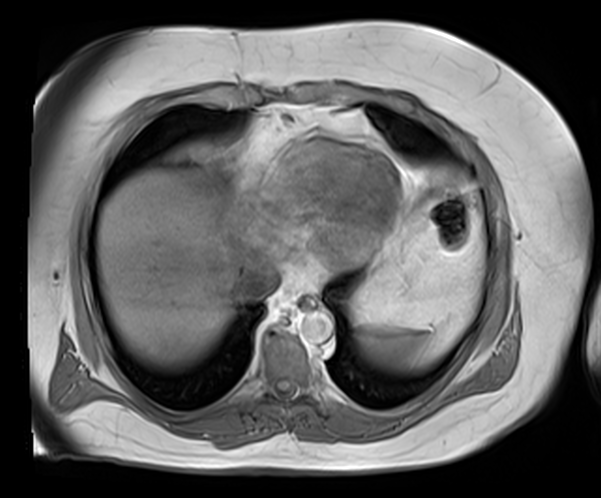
Hepatic MRI with an extracellular gadolinium agent, one level of the liver on four sequences.
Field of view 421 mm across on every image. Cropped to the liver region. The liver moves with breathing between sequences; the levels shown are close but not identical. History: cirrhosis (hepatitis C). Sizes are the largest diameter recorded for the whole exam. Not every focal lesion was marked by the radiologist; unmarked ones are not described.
1. Pre-contrast T1 with incomplete fat suppression.
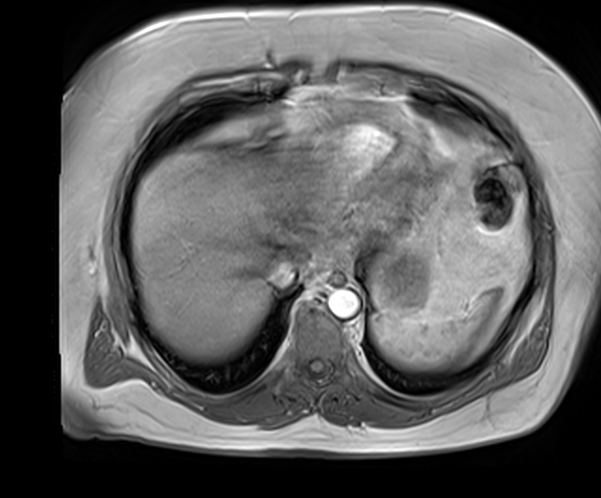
2. Arterial phase T1 with incomplete fat suppression.
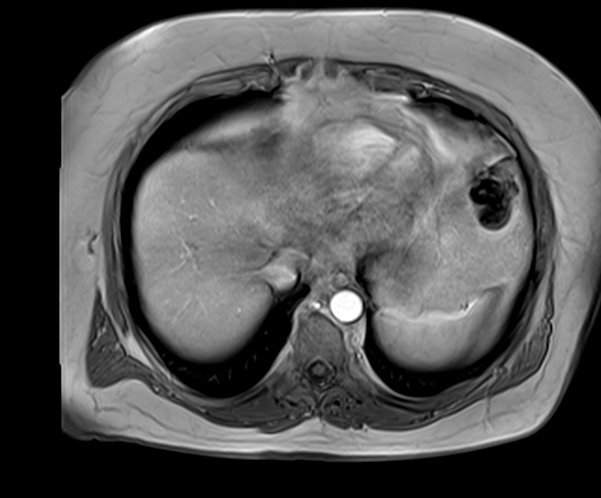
3. Portal venous phase T1, fat suppression incomplete.
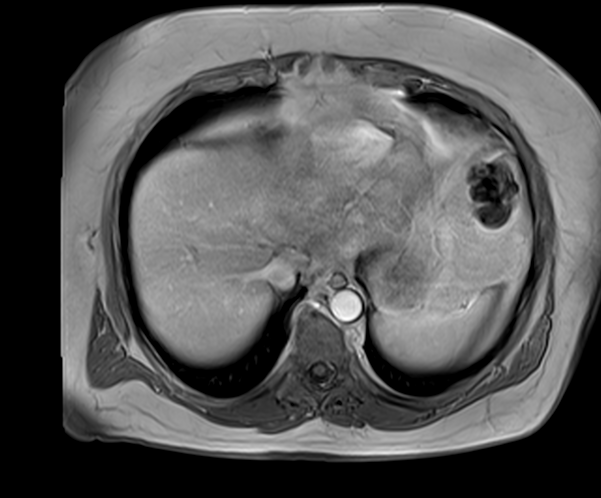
4. Delayed phase T1 with incomplete fat suppression.
IMPRESSION: No HCC was found on this exam.